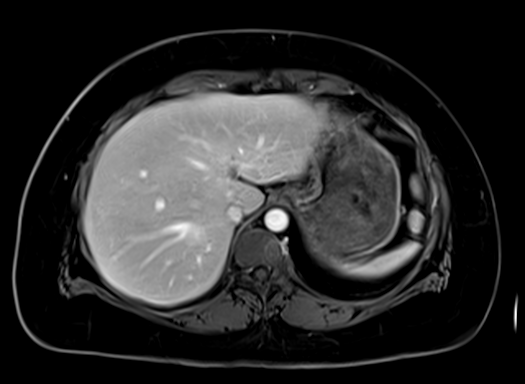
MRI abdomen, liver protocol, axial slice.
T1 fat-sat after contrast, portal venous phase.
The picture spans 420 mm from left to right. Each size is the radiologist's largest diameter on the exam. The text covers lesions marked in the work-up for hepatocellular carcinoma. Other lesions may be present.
FINDINGS: Lesion of 21 mm in segment 7. It is brighter than the liver in the portal venous phase and has no enhancing capsule. The radiologist also recorded washout in the portal venous phase, which is hard to see on this image.
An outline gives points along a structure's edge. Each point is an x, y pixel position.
The outline of the lesion runs through (194, 226) (201, 227) (206, 235) (206, 238) (201, 245) (190, 245) (185, 241) (187, 230).